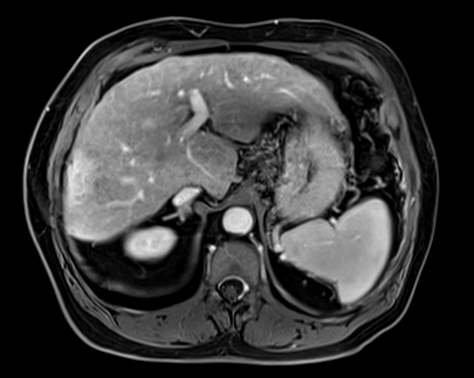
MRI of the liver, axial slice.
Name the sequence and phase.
Portal venous phase T1 with fat suppression.
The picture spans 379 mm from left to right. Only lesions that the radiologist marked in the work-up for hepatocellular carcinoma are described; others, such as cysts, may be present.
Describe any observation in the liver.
A 63 mm lesion in segments 5, 6, 7 and 8 is seen. It stays brighter than the liver in the portal venous phase (no washout) and shows no capsule. It is cut away from its widest part here.
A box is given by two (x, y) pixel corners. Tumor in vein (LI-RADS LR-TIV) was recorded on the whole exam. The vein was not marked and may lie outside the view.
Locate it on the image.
Bounding box of the lesion: (66, 153)-(98, 210).
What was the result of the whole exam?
Biopsy: hepatocellular carcinoma.